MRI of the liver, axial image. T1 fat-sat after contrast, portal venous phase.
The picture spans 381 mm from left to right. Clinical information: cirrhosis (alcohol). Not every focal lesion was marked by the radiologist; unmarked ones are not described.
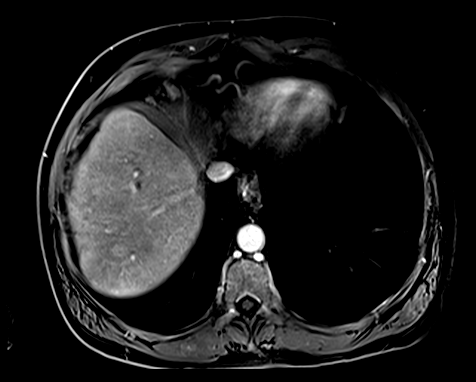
This image shows a lesion of 13 mm in segment 7. It shows no washout in the portal venous phase and shows no capsule.